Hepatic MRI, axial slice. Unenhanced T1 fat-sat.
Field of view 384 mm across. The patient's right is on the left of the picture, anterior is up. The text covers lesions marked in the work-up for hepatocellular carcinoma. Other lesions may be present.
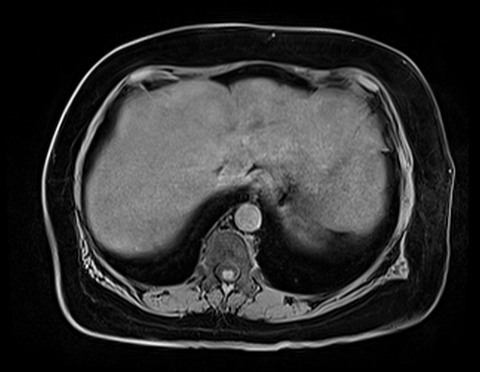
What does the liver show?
This patient had no HCC. The liver is cirrhotic.